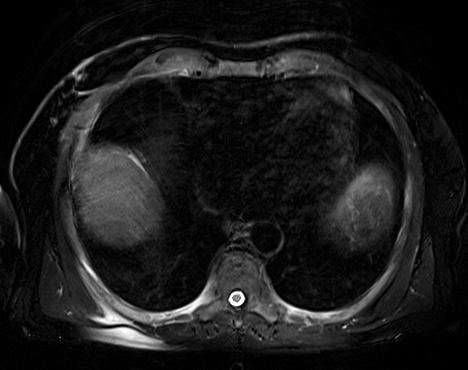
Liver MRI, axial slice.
T2 fat-sat.
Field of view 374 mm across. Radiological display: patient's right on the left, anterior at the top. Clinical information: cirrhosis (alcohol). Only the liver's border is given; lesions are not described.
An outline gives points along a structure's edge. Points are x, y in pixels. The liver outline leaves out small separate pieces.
Liver outline: (108, 154) (119, 155) (133, 165) (147, 183) (154, 197) (155, 212) (143, 232) (135, 236) (117, 236) (100, 229) (91, 220) (83, 199) (83, 185) (88, 171) (96, 163) (99, 157).